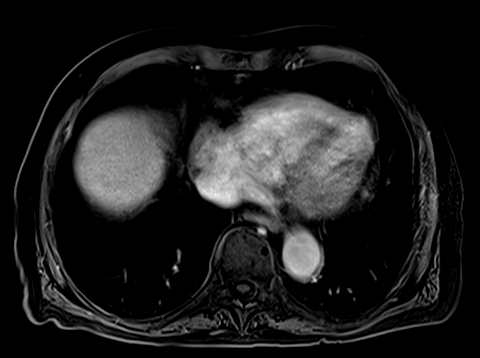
MRI abdomen, liver protocol, delayed phase T1 with fat suppression, seven axial slices through the liver from superior to inferior.
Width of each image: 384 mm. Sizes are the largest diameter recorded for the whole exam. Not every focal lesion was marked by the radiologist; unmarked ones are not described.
Image 1 of 7
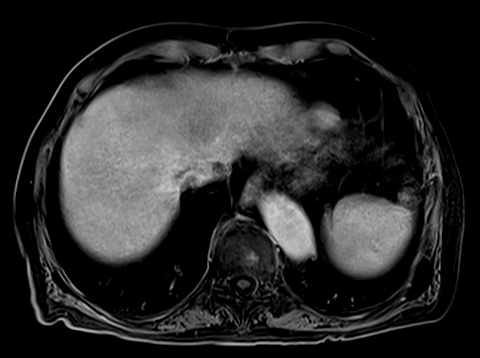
Image 2 of 7
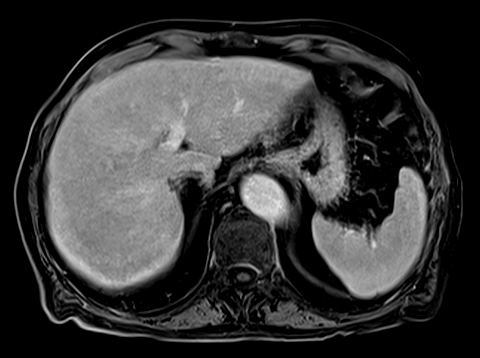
Image 3 of 7
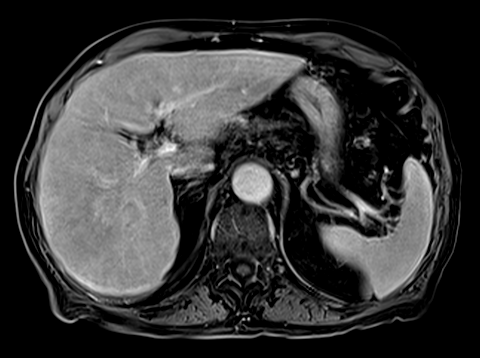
Image 4 of 7
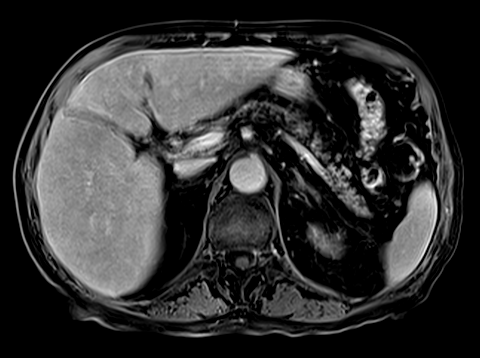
Image 5 of 7
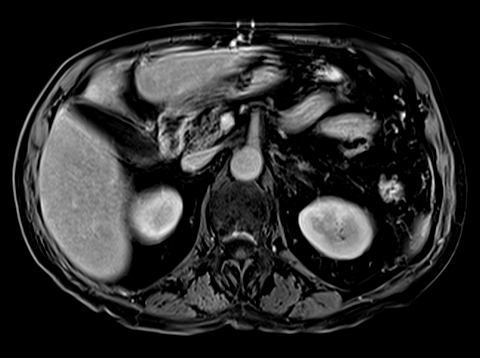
Image 6 of 7
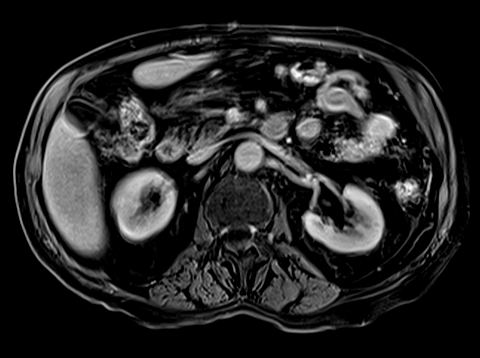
Image 7 of 7
- Impression: No hepatocellular carcinoma was diagnosed in this patient. Known cirrhosis.